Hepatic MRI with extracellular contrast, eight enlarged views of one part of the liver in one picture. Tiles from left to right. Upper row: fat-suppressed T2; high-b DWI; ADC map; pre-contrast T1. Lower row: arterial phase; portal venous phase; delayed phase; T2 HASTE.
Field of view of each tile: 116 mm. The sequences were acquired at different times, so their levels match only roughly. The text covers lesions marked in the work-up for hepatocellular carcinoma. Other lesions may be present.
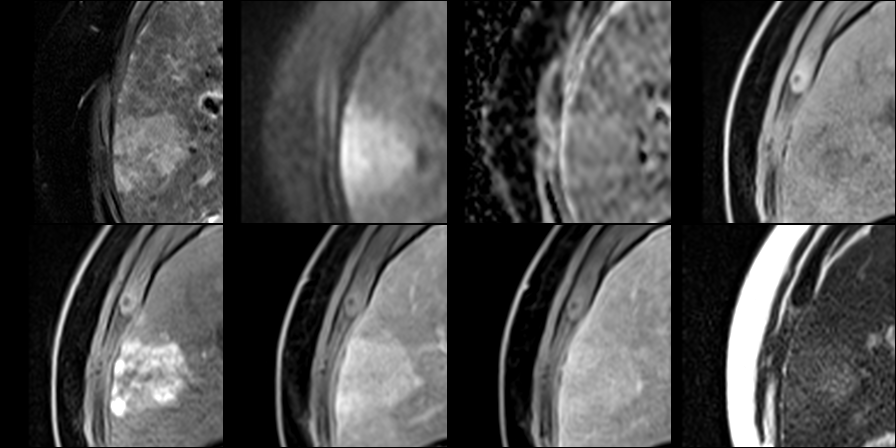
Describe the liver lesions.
This image shows a lesion of 63 mm in segments V, VI, VII and VIII. It has high signal on T2. It has high signal on high b-value diffusion. It is visible on the ADC map. It enhances more than the liver in the arterial phase. It stays brighter than the liver in the portal venous phase (no washout) and has no enhancing capsule. It remains hyperintense to the liver in the delayed phase without washout. It is not visible on pre-contrast T1.
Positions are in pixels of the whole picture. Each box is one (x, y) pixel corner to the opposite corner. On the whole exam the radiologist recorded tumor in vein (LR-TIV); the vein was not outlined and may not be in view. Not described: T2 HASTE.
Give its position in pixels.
Position of the lesion on the ADC map tile: (564, 88) to (636, 193).
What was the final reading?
Lesion of 63 mm in segments V, VI, VII and VIII. Further features on the exam: mosaic architecture. Tissue diagnosis: HCC.